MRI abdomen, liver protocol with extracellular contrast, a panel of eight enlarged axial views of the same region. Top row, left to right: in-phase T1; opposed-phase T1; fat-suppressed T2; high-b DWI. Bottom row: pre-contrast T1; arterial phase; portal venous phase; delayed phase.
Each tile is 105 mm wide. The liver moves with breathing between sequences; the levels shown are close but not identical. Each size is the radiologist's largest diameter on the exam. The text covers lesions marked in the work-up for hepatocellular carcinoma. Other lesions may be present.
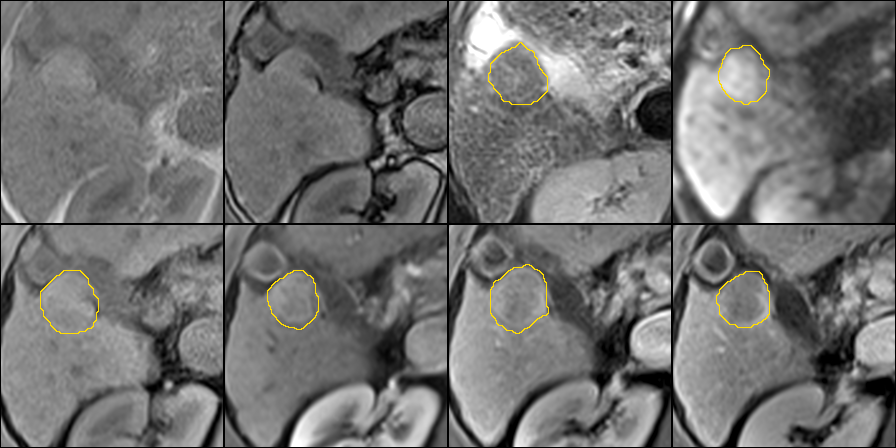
FINDINGS: An observation of 29 mm in segment 5 is seen. It is slightly brighter than the liver on T2. It has high signal on high b-value diffusion. It has nearly the same signal as the liver on pre-contrast T1. It shows arterial phase hyperenhancement. It shows subtle washout in the portal venous phase and is bordered by an enhancing capsule. It shows washout in the delayed phase.
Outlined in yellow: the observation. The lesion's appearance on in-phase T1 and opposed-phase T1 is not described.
Conclusion: 29 mm segment 5 observation. LI-RADS LR-5. Tissue diagnosis: well differentiated HCC.